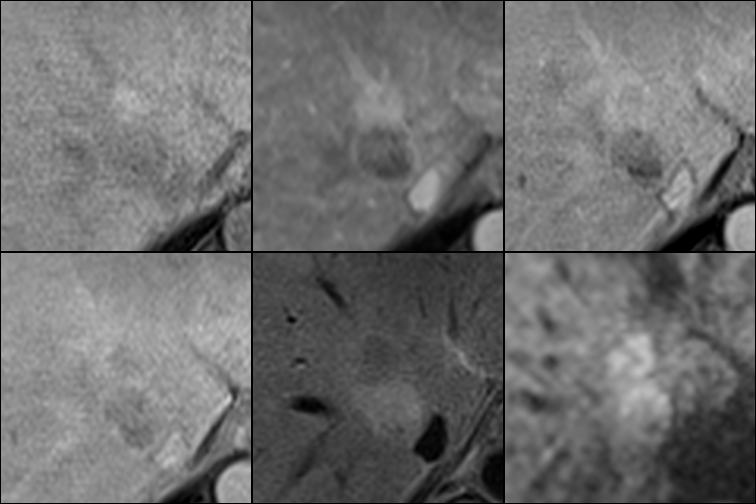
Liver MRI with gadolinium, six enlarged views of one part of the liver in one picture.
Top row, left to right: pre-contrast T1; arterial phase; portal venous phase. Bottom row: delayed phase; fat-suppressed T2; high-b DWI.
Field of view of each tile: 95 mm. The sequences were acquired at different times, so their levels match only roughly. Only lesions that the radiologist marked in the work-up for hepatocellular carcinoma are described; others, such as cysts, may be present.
FINDINGS: There is a 24 mm lesion in segment 8. It has high signal on pre-contrast T1. It is brighter than the liver in the arterial phase. It is about isointense to the liver in the portal venous phase and has an enhancing capsule. It washes out in the delayed phase. It is darker than the liver on T2. It is hyperintense on high b-value diffusion.
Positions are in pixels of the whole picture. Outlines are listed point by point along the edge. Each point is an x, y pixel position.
On the high-b DWI tile, the outline of the 24 mm lesion in segment 8 runs through 634,333 641,333 654,342 654,364 646,376 637,381 615,377 606,367 607,356.
Conclusion: Lesion of 24 mm in segment 8. Major LI-RADS features recorded: arterial phase hyperenhancement, washout and an enhancing capsule. LI-RADS LR-5. Tissue diagnosis: HCC. Also in view: a 28 mm segment 8 lesion (LR-5, biopsy-proven HCC).